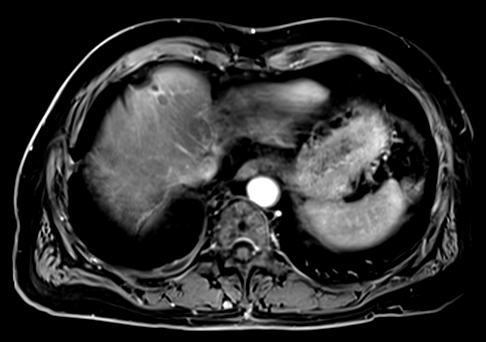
MRI abdomen, liver protocol, fat-suppressed T1, delayed phase, seven axial slices through the liver from superior to inferior.
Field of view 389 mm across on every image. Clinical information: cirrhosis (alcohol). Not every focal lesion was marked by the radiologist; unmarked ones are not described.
Image 1
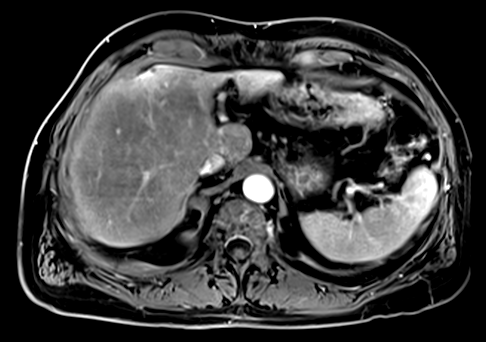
Image 2
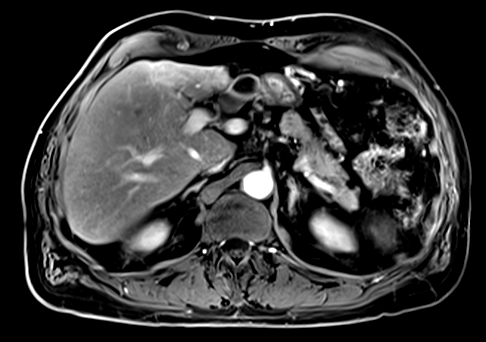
Image 3
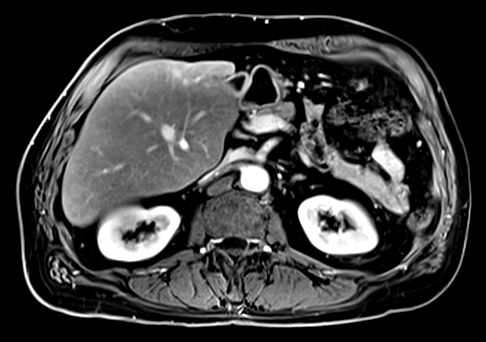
Image 4
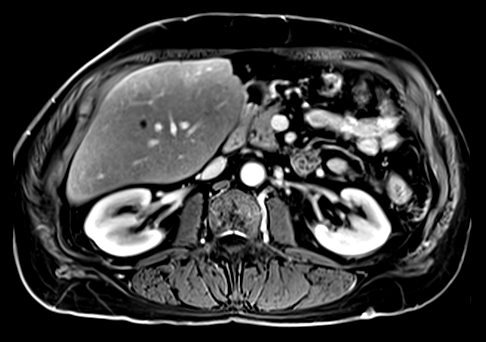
Image 5
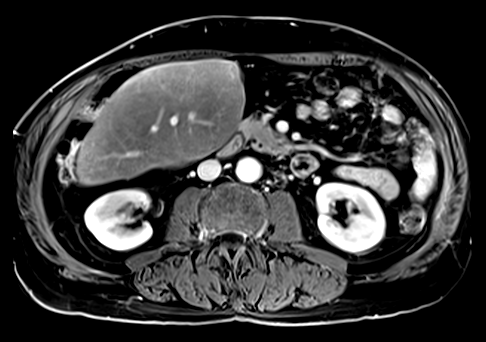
Image 6
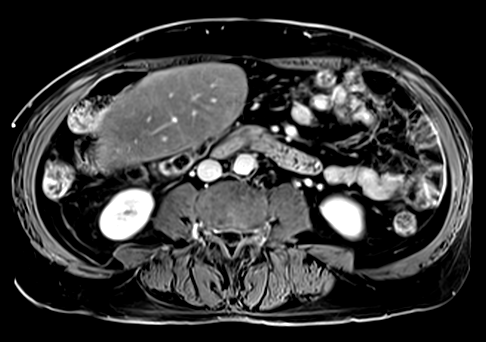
Image 7
Summary: No hepatocellular carcinoma was diagnosed in this patient.